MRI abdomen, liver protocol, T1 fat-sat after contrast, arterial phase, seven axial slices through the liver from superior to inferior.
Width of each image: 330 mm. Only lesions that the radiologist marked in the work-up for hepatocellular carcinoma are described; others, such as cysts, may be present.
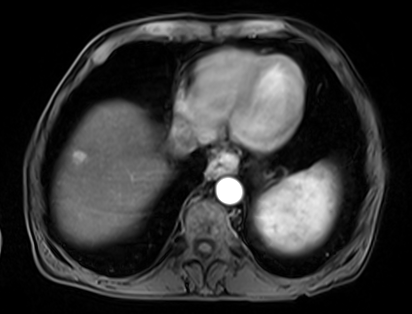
1. A 12 mm observation in segment 7 is hyperenhancing in the arterial phase.
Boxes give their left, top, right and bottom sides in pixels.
Position of the observation in segment 7: left=72, top=150, right=86, bottom=165.
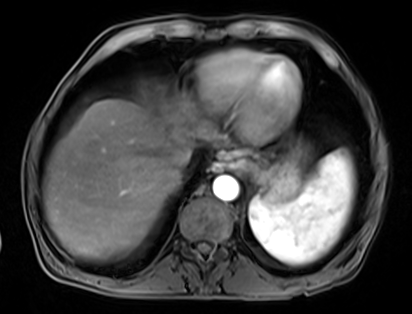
2.
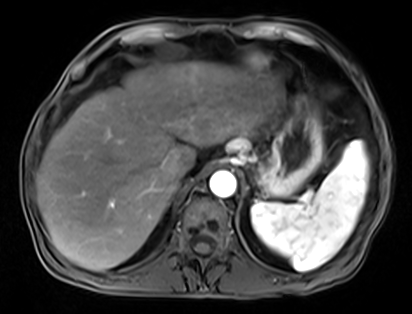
3.
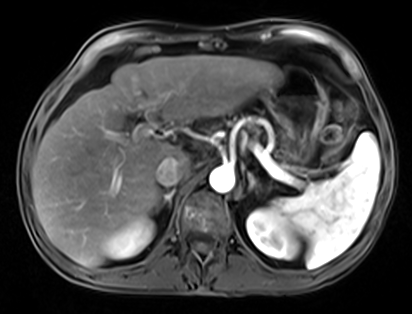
4.
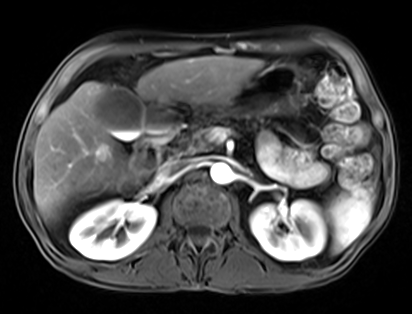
5. An observation of 15 mm in segment 5 shows arterial phase hyperenhancement. Position of the observation in segment 5: left=95, top=143, right=108, bottom=160.
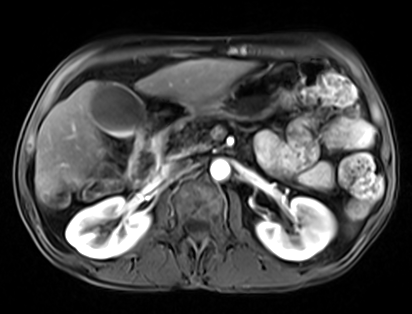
6.
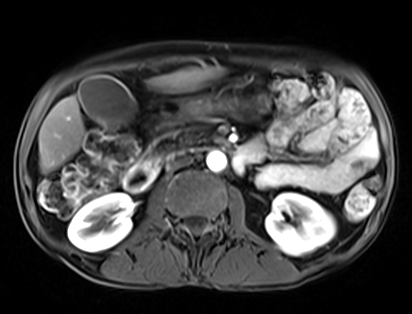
7.
Reading: The 10 mm observation in segment 6 has no correlate in the arterial phase.
Impression: Three lesions marked on this exam: 15 mm segment 5 observation, LR-4, biopsy-proven HCC; 12 mm observation in segment 7, LR-4, presumed dysplastic nodule; observation of 10 mm in segment 6, LR-4, presumed dysplastic nodule. Multiple tumors, early stage by the Barcelona criteria. Background: cirrhosis. Background liver as recorded for the exam: mild cirrhotic distortion and varices as a sign of portal hypertension.